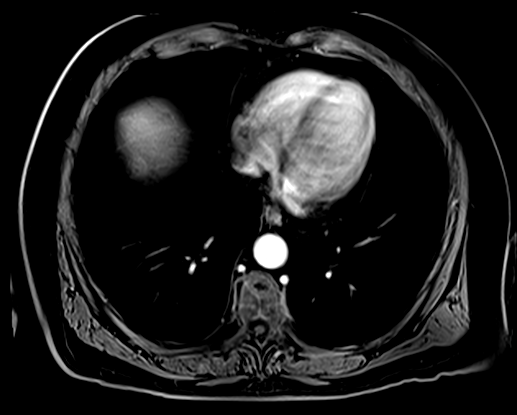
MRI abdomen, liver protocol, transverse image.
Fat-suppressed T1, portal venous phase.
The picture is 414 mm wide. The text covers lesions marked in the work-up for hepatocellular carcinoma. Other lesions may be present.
There is a 1.9 cm segment 8 lesion. It is darker than the liver in the portal venous phase (washout) and has no enhancing capsule.
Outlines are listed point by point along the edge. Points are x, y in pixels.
Outline of the lesion: 134,158 141,159 143,161 145,164 145,174 139,175 133,171. Reading of the full exam: LR-4, probably HCC. The radiologist's working diagnosis was a dysplastic nodule.